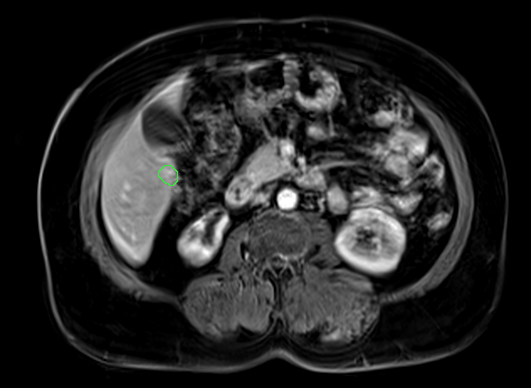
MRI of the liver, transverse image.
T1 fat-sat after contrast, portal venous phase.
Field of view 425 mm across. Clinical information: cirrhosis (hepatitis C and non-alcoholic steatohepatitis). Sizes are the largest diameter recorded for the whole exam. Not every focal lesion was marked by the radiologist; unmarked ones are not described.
There is a lesion of 18 mm in segment 5. It remains hyperintense to the liver in the portal venous phase without washout and shows no capsule. It is cut away from its widest part here.
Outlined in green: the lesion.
With all sequences, the radiologist's category is LR-5, definitely HCC. Diagnosed as hepatocellular carcinoma on imaging.